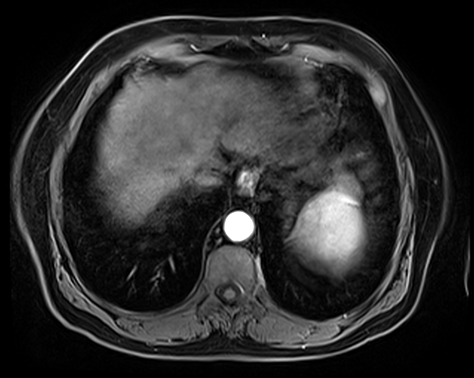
Hepatic MRI, axial slice.
Arterial phase T1 with fat suppression.
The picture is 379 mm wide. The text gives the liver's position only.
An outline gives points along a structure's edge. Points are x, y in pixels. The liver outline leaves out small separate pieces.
Liver outline: 196,74 214,74 219,77 241,78 270,89 279,105 285,111 290,113 311,136 318,140 319,144 350,176 357,189 347,184 331,180 285,159 275,158 261,153 233,149 227,144 215,141 214,152 218,157 218,165 197,164 192,166 188,170 187,174 178,181 178,183 162,193 147,208 138,223 130,224 124,221 118,214 108,195 105,175 103,173 103,146 105,144 105,136 112,115 124,94 136,86 150,83 170,83.